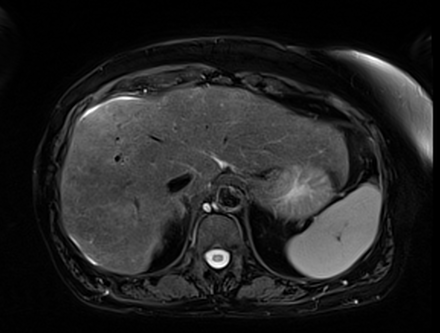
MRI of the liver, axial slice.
Fat-suppressed T2.
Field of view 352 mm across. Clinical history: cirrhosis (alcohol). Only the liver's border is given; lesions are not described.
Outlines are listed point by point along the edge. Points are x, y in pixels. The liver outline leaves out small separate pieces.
The outline of the liver runs through 206,86 232,87 244,90 264,98 301,118 323,122 333,127 344,144 347,159 347,171 342,187 339,187 339,181 333,169 320,162 288,162 264,170 253,170 240,167 210,153 209,155 220,170 192,197 189,197 183,191 183,188 192,179 190,170 166,183 166,190 179,205 176,211 167,217 162,224 152,259 146,269 141,272 122,272 96,261 74,237 63,217 63,205 61,203 63,197 63,170 75,133 85,119 101,107 116,101 155,104 170,93 185,92.